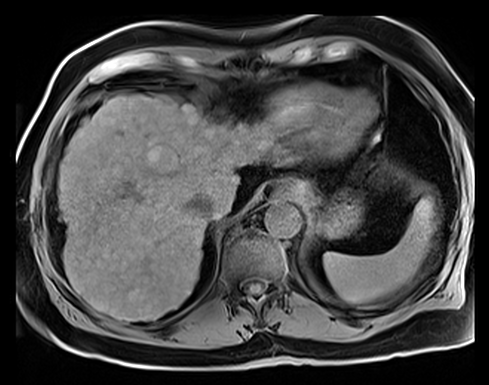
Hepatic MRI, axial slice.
Unenhanced T1 fat-sat.
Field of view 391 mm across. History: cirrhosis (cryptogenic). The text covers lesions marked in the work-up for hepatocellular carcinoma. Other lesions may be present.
Findings: This image shows a 31 mm lesion in segment 4. It is mildly hyperintense on pre-contrast T1.
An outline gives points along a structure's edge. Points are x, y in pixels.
Outline of the lesion: (158, 144) (168, 144) (177, 152) (178, 162) (174, 169) (170, 171) (159, 171) (157, 169) (151, 168) (146, 162) (145, 153) (151, 147).
Summary: Reading of the full exam: LI-RADS LR-5. Diagnosed as hepatocellular carcinoma on imaging.